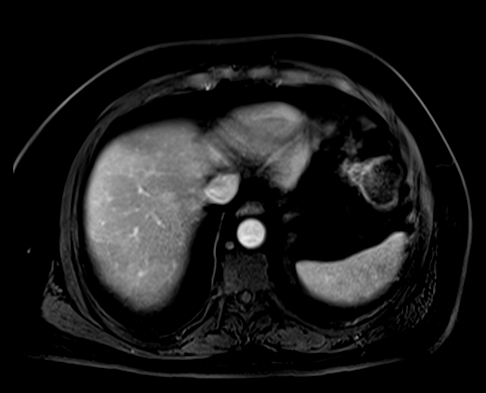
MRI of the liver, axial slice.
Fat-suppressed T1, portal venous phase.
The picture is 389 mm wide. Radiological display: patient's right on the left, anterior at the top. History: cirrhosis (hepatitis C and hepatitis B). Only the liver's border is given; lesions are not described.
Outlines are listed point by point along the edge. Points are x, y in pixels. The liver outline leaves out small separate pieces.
Liver outline: 163,125 187,125 191,126 202,135 206,135 208,133 214,135 233,154 233,163 231,168 219,168 208,172 203,176 203,182 200,185 200,191 203,194 203,204 200,207 193,227 189,247 184,258 180,282 174,294 167,302 159,306 150,309 138,309 130,306 117,296 109,285 102,270 96,263 92,251 87,245 86,238 84,236 83,223 84,187 93,162 106,144 115,138 136,130.